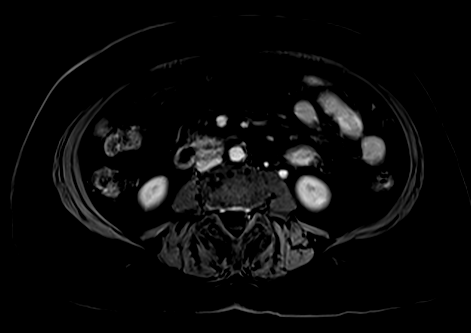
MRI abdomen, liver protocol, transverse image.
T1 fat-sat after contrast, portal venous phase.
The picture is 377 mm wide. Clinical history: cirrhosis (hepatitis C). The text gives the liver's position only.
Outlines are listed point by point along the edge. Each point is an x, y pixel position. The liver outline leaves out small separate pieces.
Liver outline: (102, 119) (108, 121) (108, 132) (104, 135) (98, 135) (96, 133) (96, 127).